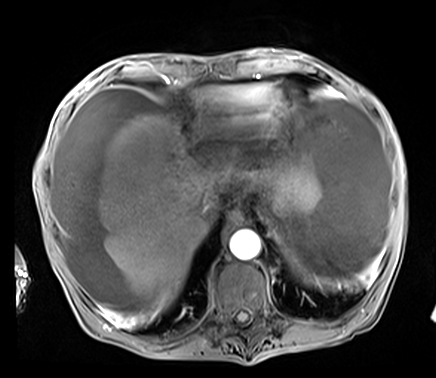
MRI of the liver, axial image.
Arterial phase T1 with fat suppression.
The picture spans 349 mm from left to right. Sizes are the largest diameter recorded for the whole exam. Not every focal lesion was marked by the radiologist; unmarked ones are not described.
- Impression: No HCC was found on this exam. Background: cirrhosis.